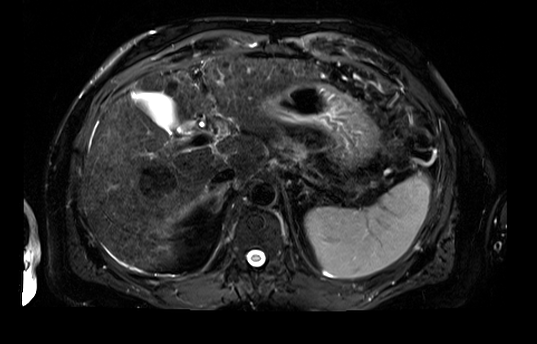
Liver MRI, axial image.
T2 fat-sat.
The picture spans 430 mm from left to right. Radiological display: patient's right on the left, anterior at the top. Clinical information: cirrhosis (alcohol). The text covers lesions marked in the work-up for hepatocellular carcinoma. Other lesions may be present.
34 mm mass in segment 5. It has low signal on T2.
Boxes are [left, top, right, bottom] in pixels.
Position of the mass: [139, 165, 176, 198]. With all sequences, the radiologist's category is LI-RADS category LR-5 (definitely HCC). Biopsy showed well differentiated hepatocellular carcinoma.